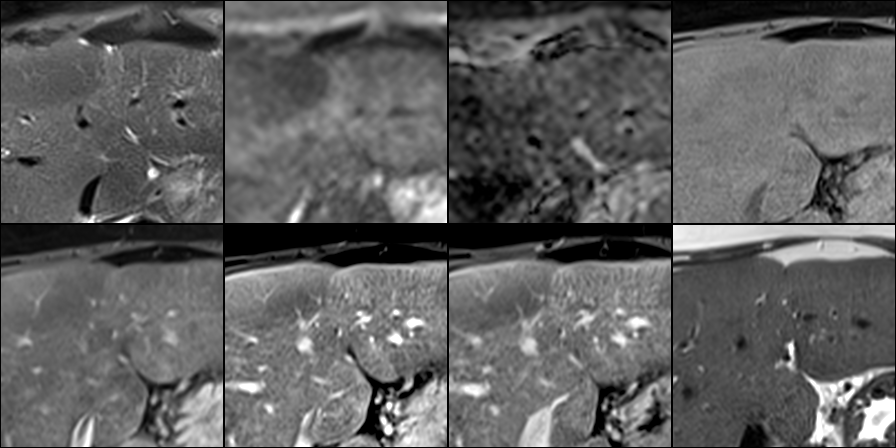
Hepatic MRI with extracellular contrast, a panel of eight enlarged axial views of the same region.
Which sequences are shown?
Tiles from left to right. Upper row: fat-suppressed T2; high-b DWI; ADC map; pre-contrast T1. Lower row: arterial phase; portal venous phase; delayed phase; T2 HASTE.
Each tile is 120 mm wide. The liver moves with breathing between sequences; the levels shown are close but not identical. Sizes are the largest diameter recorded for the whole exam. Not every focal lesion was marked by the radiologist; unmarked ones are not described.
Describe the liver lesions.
No hepatocellular carcinoma was diagnosed in this patient. Known cirrhosis.